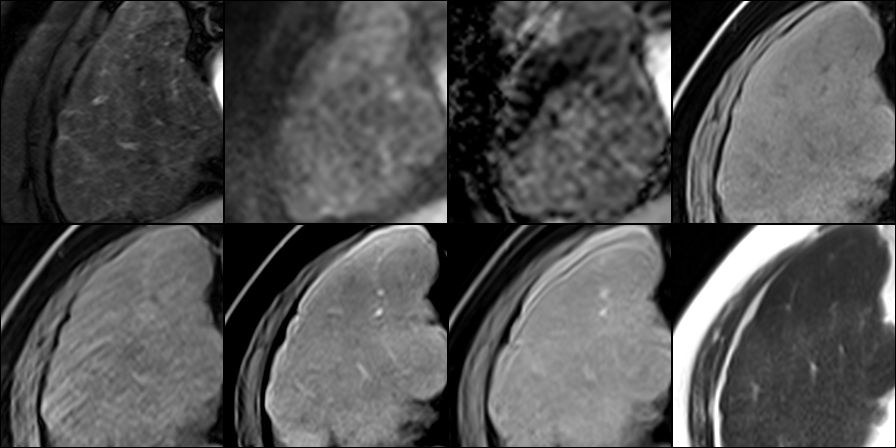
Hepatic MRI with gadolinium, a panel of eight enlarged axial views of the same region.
Tiles from left to right. Upper row: fat-suppressed T2; high-b DWI; ADC map; pre-contrast T1. Lower row: arterial phase; portal venous phase; delayed phase; T2 HASTE.
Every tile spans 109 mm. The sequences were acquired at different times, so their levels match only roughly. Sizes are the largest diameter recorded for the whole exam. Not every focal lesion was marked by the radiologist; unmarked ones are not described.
Conclusion: This patient had no HCC. The liver is cirrhotic.